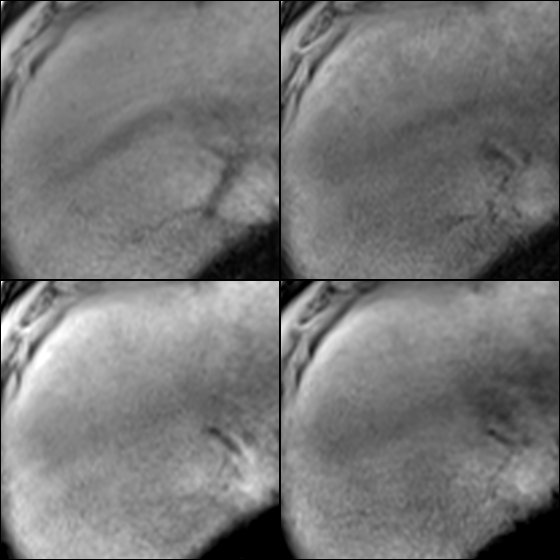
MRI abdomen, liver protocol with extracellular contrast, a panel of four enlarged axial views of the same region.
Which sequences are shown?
Tiles from left to right. Upper row: pre-contrast T1; arterial phase. Lower row: portal venous phase; delayed phase.
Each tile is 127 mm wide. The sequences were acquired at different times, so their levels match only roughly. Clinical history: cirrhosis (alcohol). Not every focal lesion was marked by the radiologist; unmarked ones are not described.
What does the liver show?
No hepatocellular carcinoma was diagnosed in this patient.